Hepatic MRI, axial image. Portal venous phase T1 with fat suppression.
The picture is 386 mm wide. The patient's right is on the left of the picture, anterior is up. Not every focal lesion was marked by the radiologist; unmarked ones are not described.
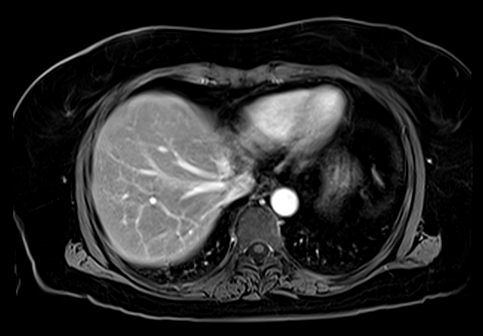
Conclusion: No hepatocellular carcinoma was diagnosed in this patient. No cirrhosis was recorded.
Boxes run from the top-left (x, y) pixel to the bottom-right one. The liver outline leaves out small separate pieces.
Bounding box of the liver: (93, 95) to (273, 261).